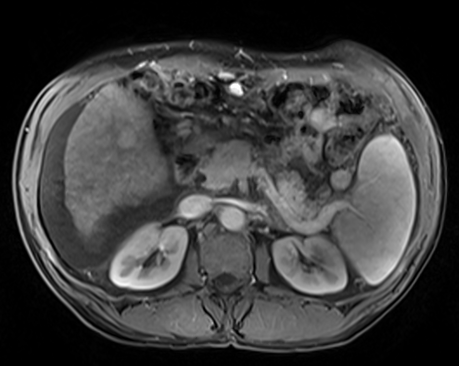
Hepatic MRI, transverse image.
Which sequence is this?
Fat-suppressed T1, arterial phase.
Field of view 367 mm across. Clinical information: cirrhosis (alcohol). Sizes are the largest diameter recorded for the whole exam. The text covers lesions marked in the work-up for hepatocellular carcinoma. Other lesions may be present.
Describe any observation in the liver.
There is a lesion of 1.8 cm in segment V. It is brighter than the liver in the arterial phase.
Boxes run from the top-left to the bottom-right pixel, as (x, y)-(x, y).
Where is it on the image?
Position of the lesion: (117, 128)-(135, 147). Box from a second reader's outline: (119, 126)-(137, 148).
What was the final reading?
With all sequences, the radiologist's category is LR-5 (definitely HCC). Diagnosed as hepatocellular carcinoma on imaging.